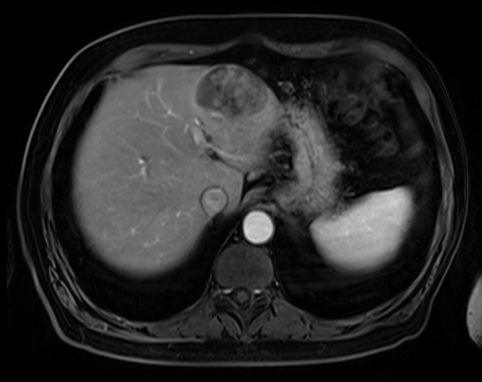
MRI abdomen, liver protocol, transverse image.
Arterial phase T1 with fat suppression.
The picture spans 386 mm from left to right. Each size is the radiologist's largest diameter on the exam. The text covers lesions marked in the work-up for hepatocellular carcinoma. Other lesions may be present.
FINDINGS: There is a lesion of 62 mm in segments 2 and 3. It is darker than the liver in the arterial phase. Arterial phase hyperenhancement was recorded for this lesion but is not obvious on this image.
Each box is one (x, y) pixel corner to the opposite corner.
Position of the lesion: (194, 64) to (268, 116).
IMPRESSION: Reading of the full exam: LR-5 (definitely HCC). HCC by imaging criteria.